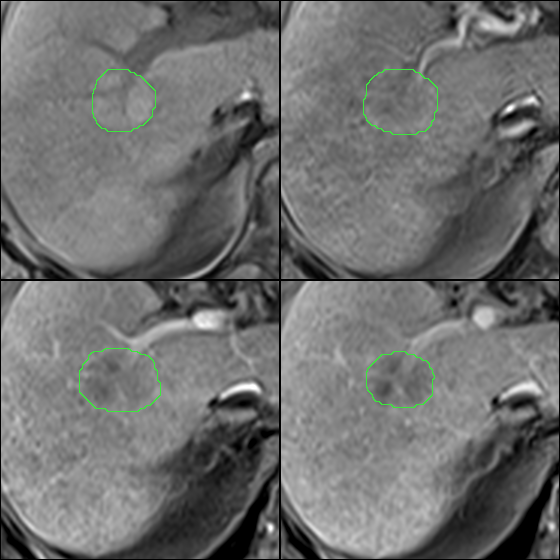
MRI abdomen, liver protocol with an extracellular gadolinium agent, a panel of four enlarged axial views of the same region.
Top row, left to right: pre-contrast T1; arterial phase. Bottom row: portal venous phase; delayed phase.
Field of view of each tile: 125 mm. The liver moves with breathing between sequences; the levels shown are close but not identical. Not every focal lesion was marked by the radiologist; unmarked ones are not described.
Reading: There is a lesion of 34 mm in segment 5. It is slightly brighter than the liver on pre-contrast T1. It is about isointense to the liver in the arterial phase. It shows washout in the portal venous phase. It washes out in the delayed phase. An enhancing capsule was recorded for this lesion. Arterial phase hyperenhancement was recorded for this lesion but is not obvious on these views.
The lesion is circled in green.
IMPRESSION: 34 mm lesion in segment 5. Major features: arterial phase hyperenhancement, washout and an enhancing capsule. Further features on the exam: nodule-in-nodule architecture and fat in the lesion. LR-5 (definitely HCC). Tissue diagnosis: well differentiated HCC.